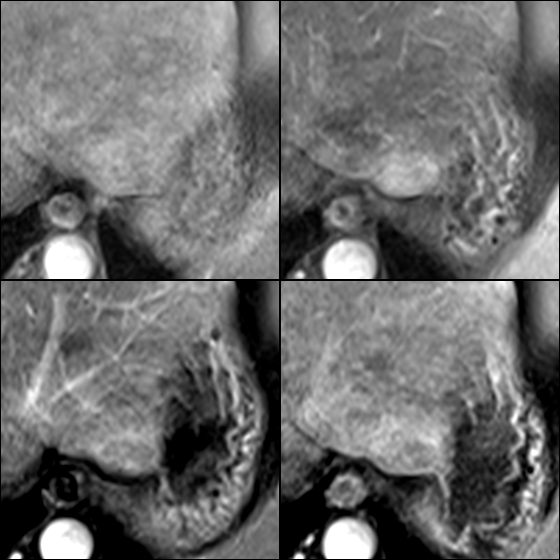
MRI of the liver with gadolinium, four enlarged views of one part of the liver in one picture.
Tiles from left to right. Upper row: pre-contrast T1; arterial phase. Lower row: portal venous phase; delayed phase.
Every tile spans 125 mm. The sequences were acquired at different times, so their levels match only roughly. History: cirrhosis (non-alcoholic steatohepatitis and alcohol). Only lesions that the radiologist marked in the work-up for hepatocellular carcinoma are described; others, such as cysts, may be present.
Description: This image shows a 28 mm segment II lesion. It is hyperenhancing in the arterial phase. It has nearly the same signal as the liver in the portal venous phase and has an enhancing capsule. It shows washout in the delayed phase. It cannot be told from the liver on pre-contrast T1.
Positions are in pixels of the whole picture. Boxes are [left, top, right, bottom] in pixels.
Position of the lesion on the arterial phase tile: [370, 153, 439, 194]. Position of the lesion on the portal venous phase tile: [99, 438, 154, 468].
Conclusion: 28 mm segment II lesion. LI-RADS category LR-5 (definitely HCC). Diagnosed as hepatocellular carcinoma on imaging.